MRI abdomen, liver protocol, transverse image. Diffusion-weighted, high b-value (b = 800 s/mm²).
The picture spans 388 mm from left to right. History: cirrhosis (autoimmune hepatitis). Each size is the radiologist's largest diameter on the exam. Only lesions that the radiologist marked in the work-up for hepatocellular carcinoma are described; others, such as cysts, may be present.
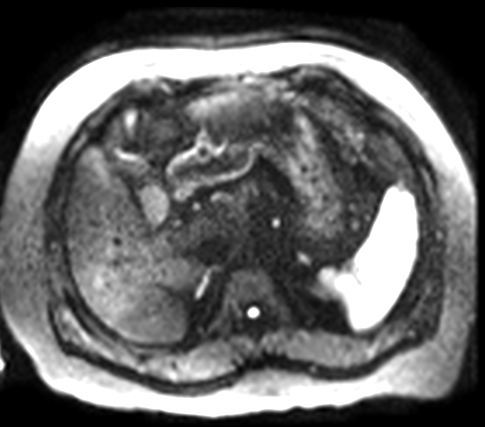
- Impression: This patient had no HCC.